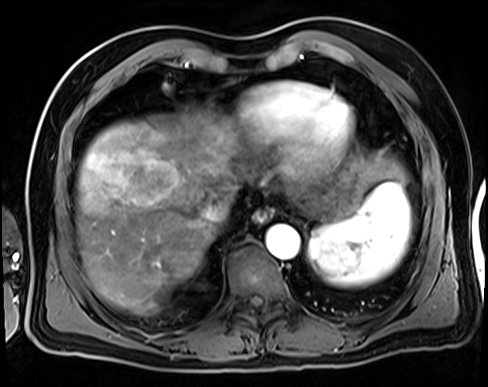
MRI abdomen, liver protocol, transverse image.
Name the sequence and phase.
Fat-suppressed T1, arterial phase.
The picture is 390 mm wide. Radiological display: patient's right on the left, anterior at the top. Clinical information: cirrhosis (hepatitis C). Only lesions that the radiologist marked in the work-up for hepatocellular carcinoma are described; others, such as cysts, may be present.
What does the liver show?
A 70 mm segment 8 lesion is seen. It shows arterial phase hyperenhancement.
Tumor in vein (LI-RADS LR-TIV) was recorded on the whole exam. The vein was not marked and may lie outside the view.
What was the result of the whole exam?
Recorded diagnosis: HCC.